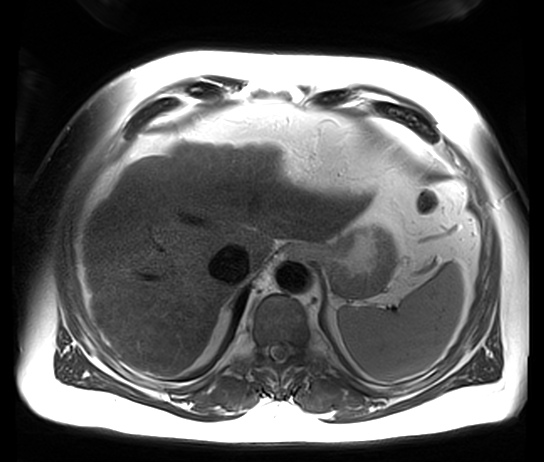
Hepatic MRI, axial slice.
T2, fat suppression incomplete.
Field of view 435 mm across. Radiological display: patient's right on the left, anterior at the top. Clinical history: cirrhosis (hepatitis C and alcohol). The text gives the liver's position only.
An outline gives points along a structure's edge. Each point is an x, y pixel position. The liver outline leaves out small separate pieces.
The outline of the liver runs through 180,138 204,138 208,141 275,141 283,145 283,150 288,158 288,169 295,177 328,183 365,182 370,180 377,182 377,186 374,194 364,204 335,221 321,233 306,234 299,238 276,238 261,253 255,255 247,254 242,241 225,240 206,259 206,270 215,279 229,281 229,285 223,293 224,307 199,338 199,342 191,350 185,352 180,360 166,365 138,365 128,360 111,342 91,305 84,268 84,233 96,202 111,196 111,189 124,167 142,160 148,155 160,151 169,151.